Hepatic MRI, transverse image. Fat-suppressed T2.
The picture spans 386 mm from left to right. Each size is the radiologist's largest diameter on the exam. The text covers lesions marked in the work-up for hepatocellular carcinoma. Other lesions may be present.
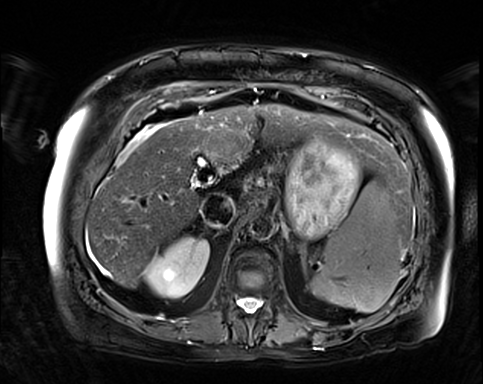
FINDINGS: A 44 mm lesion in segment 4 is seen. It has nearly the same signal as the liver on T2.
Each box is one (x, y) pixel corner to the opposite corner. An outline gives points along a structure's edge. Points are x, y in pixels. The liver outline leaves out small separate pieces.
Position of the lesion: (205, 127) to (251, 161).
The outline of the liver runs through 265,106 277,106 300,114 348,121 379,135 387,141 405,167 410,186 408,242 403,243 397,210 385,178 375,168 365,163 360,153 350,142 341,137 329,136 307,136 301,140 267,139 263,135 264,120 258,114 254,114 256,135 251,143 250,152 242,160 224,166 217,166 205,152 196,151 192,155 192,170 187,177 186,184 201,199 198,213 187,224 159,238 152,259 140,271 133,273 131,277 120,279 113,270 97,257 92,248 89,218 95,209 98,194 109,179 157,130 181,121.